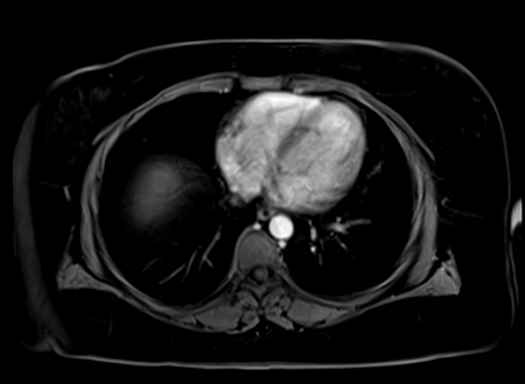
Hepatic MRI, axial slice.
T1 fat-sat after contrast, portal venous phase.
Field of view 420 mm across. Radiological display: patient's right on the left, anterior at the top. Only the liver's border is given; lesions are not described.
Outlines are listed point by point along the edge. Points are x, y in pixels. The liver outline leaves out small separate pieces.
The liver's border passes through 153,161 170,161 179,164 189,171 194,179 194,184 191,197 183,208 173,217 173,219 158,229 148,232 146,230 138,229 131,218 130,208 128,206 128,184 139,166 146,162.